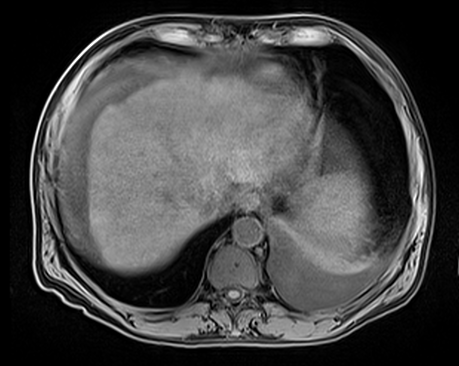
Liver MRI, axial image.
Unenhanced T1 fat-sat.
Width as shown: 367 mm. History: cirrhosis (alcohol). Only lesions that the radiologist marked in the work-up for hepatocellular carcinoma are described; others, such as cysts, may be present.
{"findings": "There is a 28 mm segment 8 observation. It is about isointense to the liver on pre-contrast T1.",
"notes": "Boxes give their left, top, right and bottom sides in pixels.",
"position": "Position of the observation: left=181, top=181, right=203, bottom=206.", "impression": "With all sequences, the radiologist's category is LR-5, definitely HCC. Tissue diagnosis: HCC."}